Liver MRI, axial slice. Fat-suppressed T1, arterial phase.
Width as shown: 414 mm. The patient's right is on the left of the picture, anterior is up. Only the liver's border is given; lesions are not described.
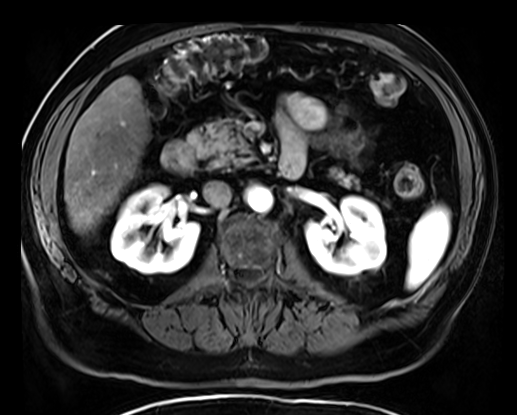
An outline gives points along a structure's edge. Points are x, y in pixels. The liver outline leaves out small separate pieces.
Liver outline: 128,76 135,81 141,90 143,108 146,116 147,134 141,151 134,164 134,169 126,185 109,206 93,234 90,236 83,236 77,233 69,222 68,203 65,199 67,154 70,149 75,130 84,114 111,86.